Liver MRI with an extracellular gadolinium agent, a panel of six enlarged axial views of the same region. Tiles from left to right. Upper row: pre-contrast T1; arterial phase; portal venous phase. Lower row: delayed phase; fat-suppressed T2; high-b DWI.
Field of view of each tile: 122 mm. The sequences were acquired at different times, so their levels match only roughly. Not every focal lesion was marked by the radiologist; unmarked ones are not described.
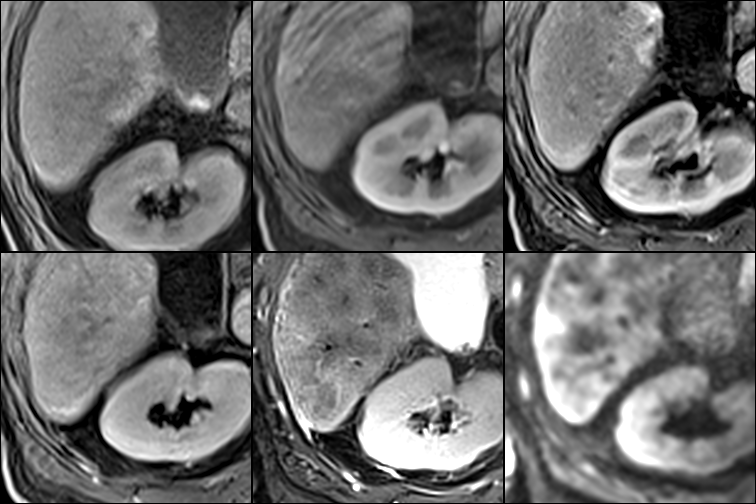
This patient had no HCC. Background: cirrhosis.